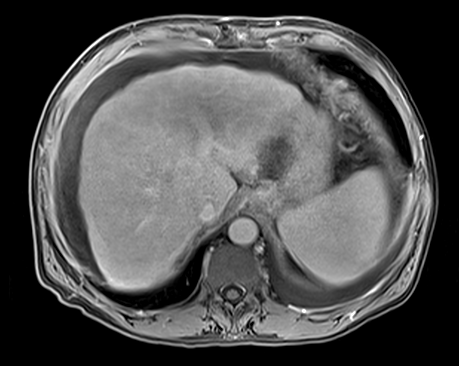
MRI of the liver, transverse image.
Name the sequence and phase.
Fat-suppressed T1, delayed phase.
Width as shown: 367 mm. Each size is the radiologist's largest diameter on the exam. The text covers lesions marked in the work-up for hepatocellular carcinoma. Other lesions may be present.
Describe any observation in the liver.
There is a 24 mm segment VIII lesion. It is about isointense to the liver in the delayed phase and is bordered by an enhancing capsule. Washout in the delayed phase was recorded for this lesion and is subtle at most on this image.
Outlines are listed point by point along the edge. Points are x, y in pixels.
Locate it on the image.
Outline of the lesion: 186,159 194,160 199,166 199,173 195,177 183,175 178,171 178,164 182,160.
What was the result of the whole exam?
On the whole exam it was read as LR-5, definitely HCC. Biopsy: hepatocellular carcinoma.